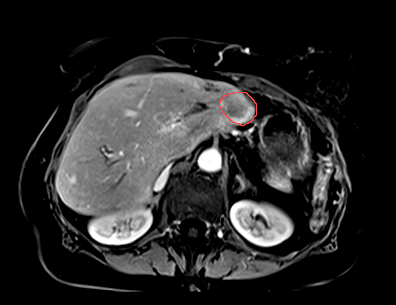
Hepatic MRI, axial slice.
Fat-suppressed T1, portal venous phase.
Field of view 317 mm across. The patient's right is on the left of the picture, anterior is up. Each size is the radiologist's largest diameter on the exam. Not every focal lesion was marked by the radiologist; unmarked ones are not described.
Reading: This image shows an observation of 32 mm in the liver. It washes out in the portal venous phase and is bordered by an enhancing capsule.
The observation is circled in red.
Impression: On the whole exam it was read as LR-5, definitely HCC. Biopsy showed moderately differentiated hepatocellular carcinoma.